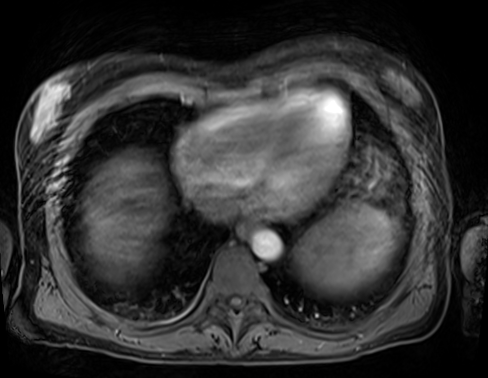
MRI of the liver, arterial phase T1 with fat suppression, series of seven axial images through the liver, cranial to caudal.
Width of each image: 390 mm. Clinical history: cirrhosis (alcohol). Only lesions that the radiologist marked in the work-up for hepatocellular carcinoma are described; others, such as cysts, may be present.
(1/7)
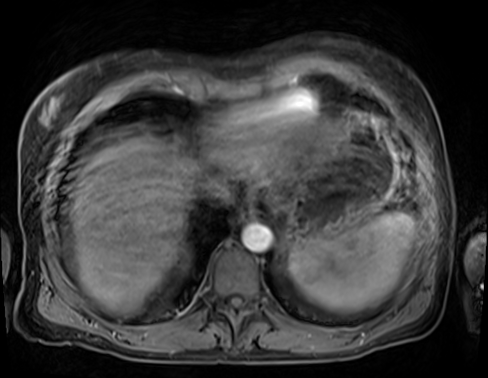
(2/7)
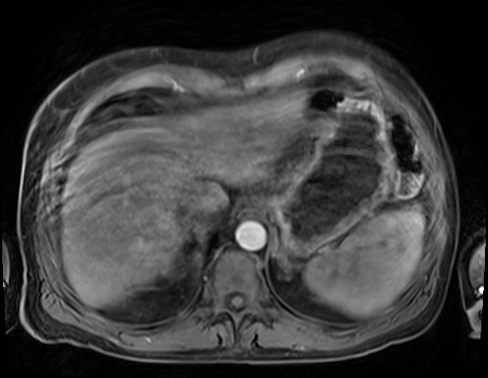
(3/7)
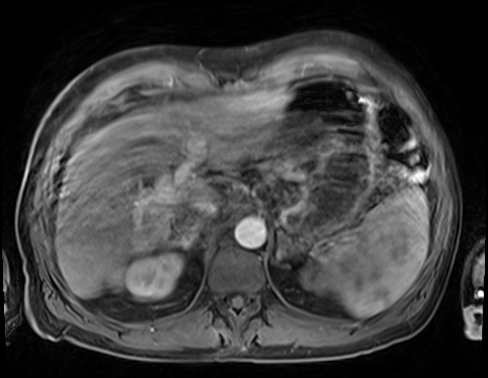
(4/7)
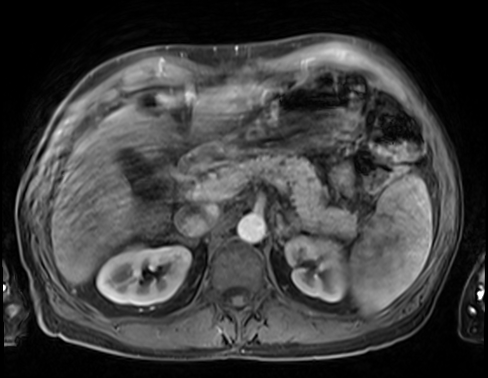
(5/7)
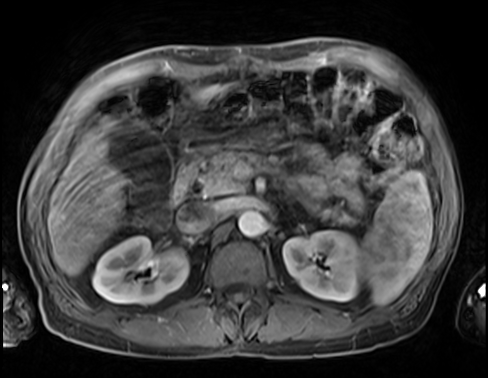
(6/7)
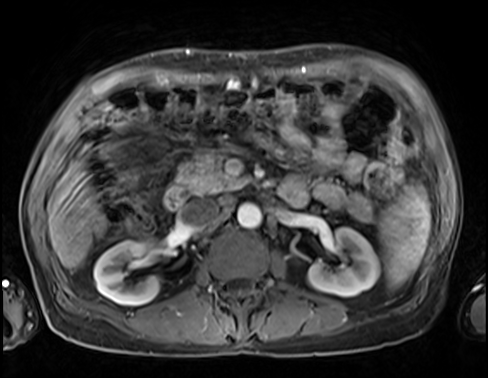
(7/7)
No HCC was found on this exam.